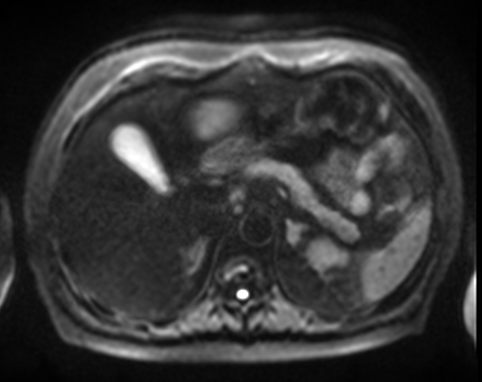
Hepatic MRI, transverse image.
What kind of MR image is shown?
Diffusion-weighted, high b-value (b = 600).
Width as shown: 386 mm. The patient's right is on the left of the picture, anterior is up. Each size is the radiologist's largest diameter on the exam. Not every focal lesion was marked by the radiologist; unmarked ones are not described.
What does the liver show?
This image shows a mass of 6.2 cm in segments 2 and 3. It is much brighter than the liver on high b-value diffusion. This slice passes off its center.
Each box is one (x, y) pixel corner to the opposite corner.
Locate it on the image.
Position of the mass: (195, 100) to (238, 137).